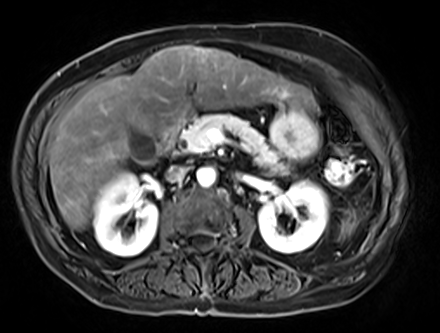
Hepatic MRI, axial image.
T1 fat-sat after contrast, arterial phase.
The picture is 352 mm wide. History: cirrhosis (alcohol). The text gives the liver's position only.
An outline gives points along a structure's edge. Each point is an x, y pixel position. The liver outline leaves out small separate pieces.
The liver's border passes through (169, 49) (214, 50) (242, 59) (252, 65) (279, 76) (291, 85) (303, 88) (310, 100) (301, 96) (265, 96) (254, 102) (238, 106) (214, 106) (202, 104) (182, 112) (162, 126) (158, 127) (134, 124) (127, 119) (124, 126) (125, 154) (122, 159) (113, 163) (108, 168) (101, 182) (94, 188) (89, 197) (87, 215) (84, 223) (78, 224) (69, 221) (62, 212) (55, 194) (52, 179) (54, 147) (62, 124) (89, 96) (104, 87) (131, 78) (139, 70) (158, 57) (162, 52).